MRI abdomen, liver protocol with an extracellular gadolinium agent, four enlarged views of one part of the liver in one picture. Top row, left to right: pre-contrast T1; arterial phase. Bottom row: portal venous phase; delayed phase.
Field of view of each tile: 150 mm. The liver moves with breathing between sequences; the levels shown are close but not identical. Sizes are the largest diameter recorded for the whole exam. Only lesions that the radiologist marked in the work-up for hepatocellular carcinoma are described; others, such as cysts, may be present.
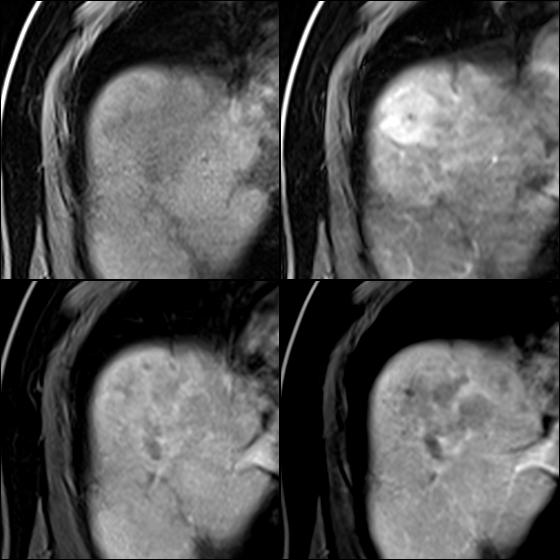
Description: There is a lesion of 70 mm in segment 8. It is darker than the liver on pre-contrast T1. It is hyperenhancing in the arterial phase. It has nearly the same signal as the liver in the portal venous phase. It is darker than the liver in the delayed phase (washout) and has an enhancing capsule.
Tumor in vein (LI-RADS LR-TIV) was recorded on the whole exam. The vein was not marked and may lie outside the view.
Impression: Lesion of 70 mm in segment 8. Further features on the exam: mosaic architecture, blood products in the lesion and necrosis. Recorded as hepatocellular carcinoma.